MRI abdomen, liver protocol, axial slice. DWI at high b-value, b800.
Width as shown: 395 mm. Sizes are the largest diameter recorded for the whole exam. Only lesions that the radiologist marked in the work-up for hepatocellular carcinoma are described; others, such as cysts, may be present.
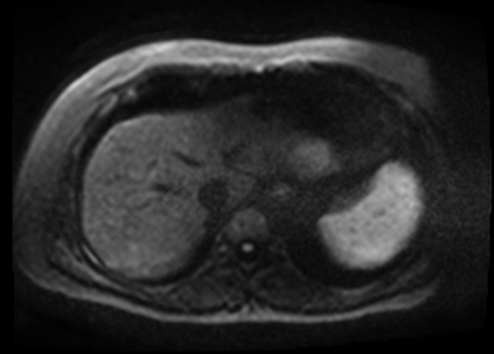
A 37 mm lesion in segment 2 is seen. It has high signal on high b-value diffusion. With all sequences, the radiologist's category is LI-RADS LR-5. HCC by imaging criteria.